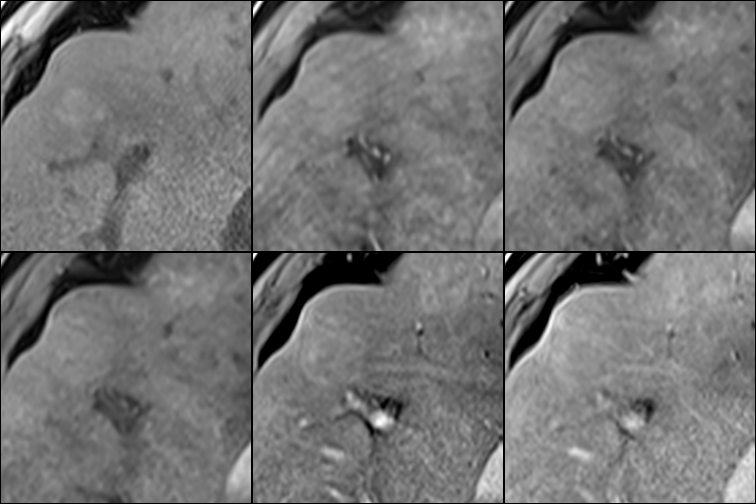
Liver MRI with extracellular contrast, six enlarged views of one part of the liver in one picture.
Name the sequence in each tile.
Top row, left to right: pre-contrast T1; first of three arterial acquisitions; second of three arterial acquisitions. Bottom row: arterial phase, third of three in one breath-hold; portal venous phase; delayed phase.
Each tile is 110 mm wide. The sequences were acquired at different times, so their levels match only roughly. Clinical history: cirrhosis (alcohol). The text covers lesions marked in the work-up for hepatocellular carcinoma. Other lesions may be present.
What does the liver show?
A 28 mm segment 8 nodule is seen. It is mildly hyperintense on pre-contrast T1. It is brighter than the liver in the arterial phase. It shows no washout in the portal venous phase and has an enhancing capsule. It does not wash out in the delayed phase.
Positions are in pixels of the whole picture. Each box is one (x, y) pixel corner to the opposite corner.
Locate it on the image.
Position of the 28 mm nodule in segment 8 on the portal venous phase tile: (309, 339) to (354, 381). On the pre-contrast T1 tile, the 28 mm nodule in segment 8 lies within (59, 91) to (104, 123).
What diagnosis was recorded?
28 mm nodule in segment 8. LI-RADS LR-5. Diagnosed as hepatocellular carcinoma on imaging. A further 15 mm segment 8 nodule is also in view (LR-5, HCC by imaging).